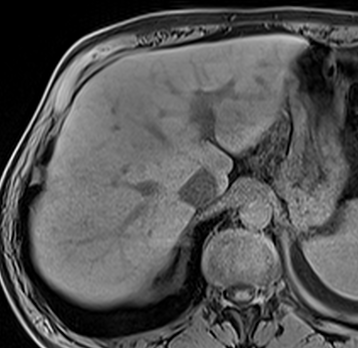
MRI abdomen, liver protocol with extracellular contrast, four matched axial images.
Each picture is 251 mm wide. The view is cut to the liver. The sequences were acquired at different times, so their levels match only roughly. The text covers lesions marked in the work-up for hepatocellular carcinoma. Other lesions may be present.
1. Unenhanced T1 fat-sat.
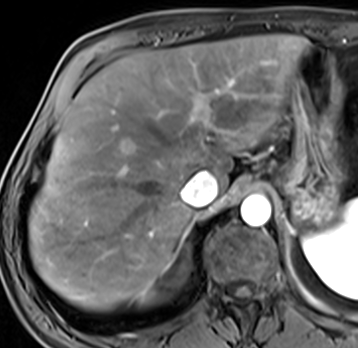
2. T1 fat-sat after contrast, arterial phase.
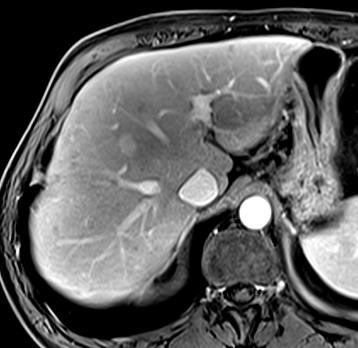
3. T1 fat-sat after contrast, portal venous phase.
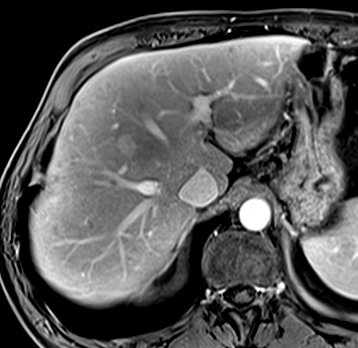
4. T1 fat-sat after contrast, delayed phase.
- Impression: No HCC was found on this exam. No cirrhosis was recorded.